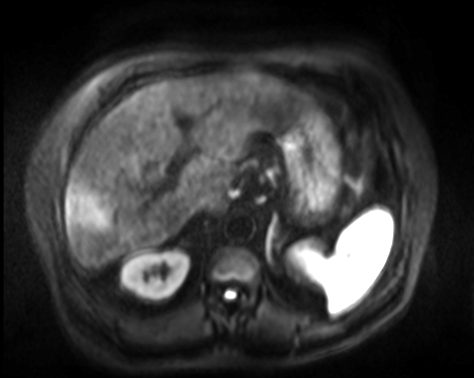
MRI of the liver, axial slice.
DWI at high b-value (b = 600).
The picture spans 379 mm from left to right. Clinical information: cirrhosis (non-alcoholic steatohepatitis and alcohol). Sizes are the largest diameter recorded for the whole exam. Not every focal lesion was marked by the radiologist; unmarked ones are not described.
{"findings": "This image shows a lesion of 63 mm in segments 5, 6, 7 and 8. It is brighter than the liver on high b-value diffusion.",
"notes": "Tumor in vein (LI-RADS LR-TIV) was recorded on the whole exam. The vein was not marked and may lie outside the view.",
"impression": "Tissue diagnosis: HCC."}